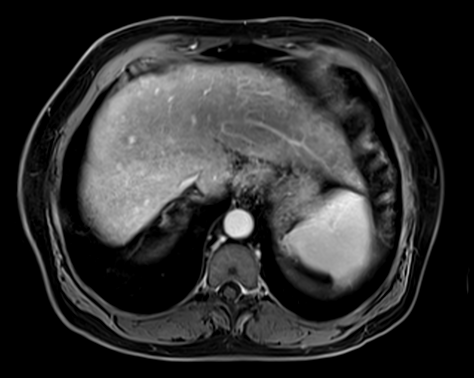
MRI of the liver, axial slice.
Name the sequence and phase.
Fat-suppressed T1, portal venous phase.
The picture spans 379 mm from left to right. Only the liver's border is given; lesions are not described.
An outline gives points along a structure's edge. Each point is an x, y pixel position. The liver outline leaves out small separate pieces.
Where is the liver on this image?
The liver's border passes through 233,68 253,70 273,77 301,105 327,124 335,132 341,142 350,166 358,177 360,184 356,181 347,180 327,169 317,168 303,162 271,158 238,149 228,144 220,137 216,137 224,163 224,181 221,190 216,195 206,192 199,186 204,177 203,172 193,172 183,178 175,186 174,191 153,208 126,236 117,239 102,233 99,230 86,202 86,176 90,156 93,150 96,126 105,107 126,87 141,78 164,77 185,71 214,71 229,70.